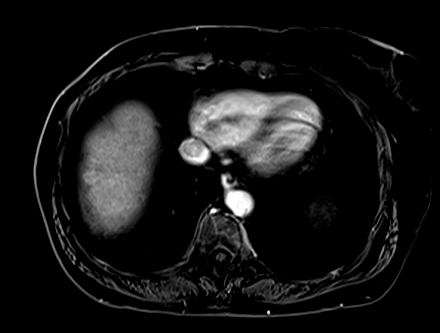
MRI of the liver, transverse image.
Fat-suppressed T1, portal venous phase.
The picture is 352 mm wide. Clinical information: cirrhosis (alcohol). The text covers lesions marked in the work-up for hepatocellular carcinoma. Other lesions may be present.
FINDINGS: This image shows a 1.4 cm nodule in segment 7. It is about isointense to the liver in the portal venous phase. An enhancing capsule in the portal venous phase was recorded for this lesion. Washout in the portal venous phase was recorded for this lesion and is subtle at most on this image.
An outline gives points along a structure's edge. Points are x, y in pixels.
Outline of the nodule: (86, 172) (92, 173) (94, 179) (93, 184) (87, 184) (84, 179) (84, 174).